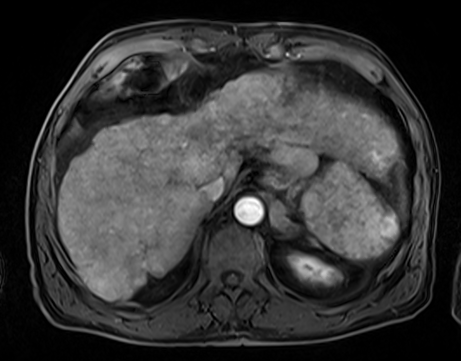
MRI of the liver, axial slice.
T1 fat-sat after contrast, arterial phase.
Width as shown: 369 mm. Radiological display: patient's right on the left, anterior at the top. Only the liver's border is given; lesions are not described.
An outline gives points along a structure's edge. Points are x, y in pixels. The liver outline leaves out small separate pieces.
The outline of the liver runs through 255,71 276,72 289,77 301,87 311,88 365,106 380,117 396,137 398,160 387,173 374,176 336,154 327,151 316,151 306,143 293,143 281,137 278,137 265,150 255,151 249,147 241,147 237,151 239,163 229,185 224,175 219,174 197,187 197,192 206,197 208,205 199,216 184,251 160,273 146,268 143,271 143,278 140,283 122,297 106,298 98,295 82,278 63,243 59,230 58,211 68,167 92,145 94,139 103,131 138,120 190,114 211,100 227,83 240,75.